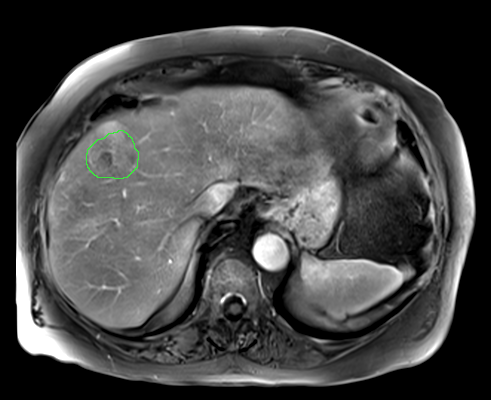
MRI of the liver, axial slice.
Portal venous phase T1 with fat suppression.
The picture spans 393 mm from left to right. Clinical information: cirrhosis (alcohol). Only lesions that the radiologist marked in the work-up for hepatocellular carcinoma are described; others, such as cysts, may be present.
Reading: 57 mm lesion in segment VIII. It shows subtle washout in the portal venous phase. It is cut away from its widest part here. The radiologist also recorded an enhancing capsule in the portal venous phase.
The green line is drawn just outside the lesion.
IMPRESSION: On the whole exam it was read as LI-RADS LR-5. Diagnosed as hepatocellular carcinoma on imaging.